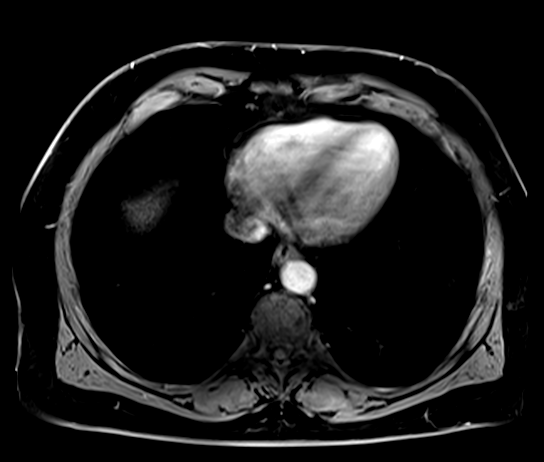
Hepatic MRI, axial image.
Portal venous phase T1 with fat suppression.
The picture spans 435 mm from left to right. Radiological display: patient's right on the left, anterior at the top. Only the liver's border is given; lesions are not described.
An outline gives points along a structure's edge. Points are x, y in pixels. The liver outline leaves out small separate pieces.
The liver's border passes through (167, 183) (173, 183) (174, 189) (162, 210) (162, 214) (147, 229) (143, 231) (136, 231) (136, 229) (129, 224) (129, 220) (121, 207) (121, 202) (125, 198) (140, 195) (142, 193) (148, 193) (156, 187).